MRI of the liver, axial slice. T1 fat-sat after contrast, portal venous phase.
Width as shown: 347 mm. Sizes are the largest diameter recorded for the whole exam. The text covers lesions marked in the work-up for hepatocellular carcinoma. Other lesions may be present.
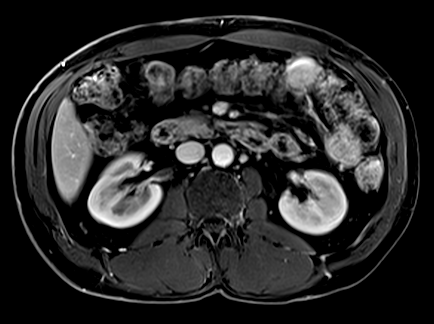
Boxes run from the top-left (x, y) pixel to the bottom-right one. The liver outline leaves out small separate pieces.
The liver lies within (52, 99) to (91, 202).